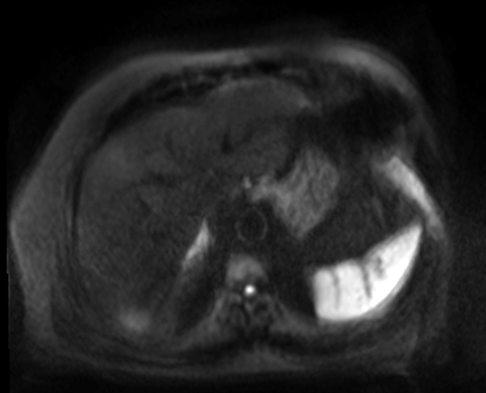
MRI abdomen, liver protocol, axial image.
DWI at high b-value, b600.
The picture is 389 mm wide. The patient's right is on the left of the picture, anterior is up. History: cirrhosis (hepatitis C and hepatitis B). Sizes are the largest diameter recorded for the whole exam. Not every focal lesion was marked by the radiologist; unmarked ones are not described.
- Findings: Observation of 14 mm in segment I. It has high signal on high b-value diffusion. This slice passes off its center.
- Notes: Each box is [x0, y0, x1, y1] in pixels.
- Position: Bounding box of the observation: [230, 188, 238, 198].
- Impression: On the whole exam it was read as LR-5 (definitely HCC). HCC by imaging criteria.